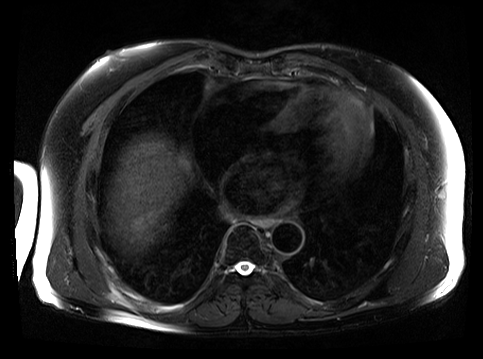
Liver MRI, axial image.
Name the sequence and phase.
T2 with fat suppression.
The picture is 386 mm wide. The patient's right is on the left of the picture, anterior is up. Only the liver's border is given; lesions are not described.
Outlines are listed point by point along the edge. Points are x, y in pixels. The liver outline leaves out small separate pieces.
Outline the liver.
The outline of the liver runs through 147,137 160,138 167,141 188,165 188,178 183,188 183,192 167,214 156,225 153,231 141,244 136,247 131,247 123,243 118,237 109,215 109,203 123,154 134,141.